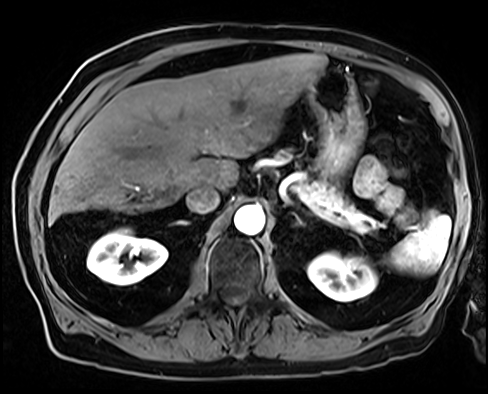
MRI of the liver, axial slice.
Fat-suppressed T1, arterial phase.
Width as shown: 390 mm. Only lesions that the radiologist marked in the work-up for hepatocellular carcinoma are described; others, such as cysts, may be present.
IMPRESSION: No hepatocellular carcinoma was diagnosed in this patient. Background: cirrhosis.